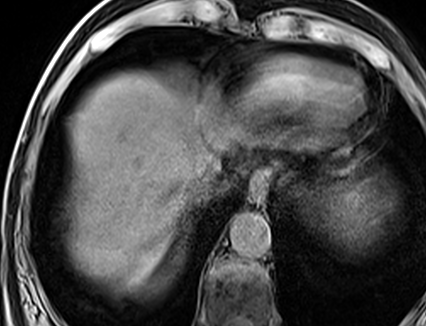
Hepatic MRI with gadolinium, six matched axial images.
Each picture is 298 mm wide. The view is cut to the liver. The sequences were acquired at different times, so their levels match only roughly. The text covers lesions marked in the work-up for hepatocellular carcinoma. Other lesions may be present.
Image 1: Pre-contrast T1 with fat suppression.
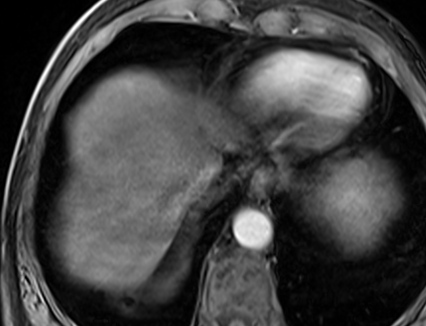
Image 2: T1 fat-sat after contrast, arterial phase.
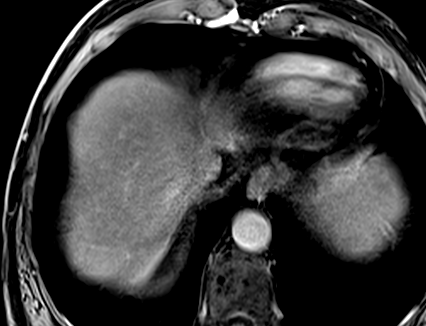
Image 3: Fat-suppressed T1, portal venous phase.
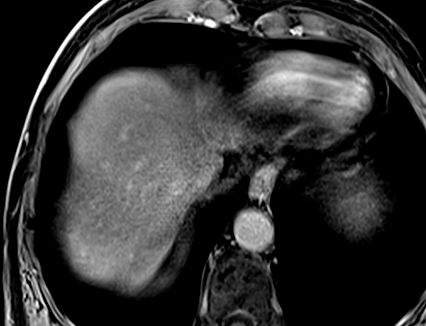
Image 4: Delayed phase T1 with fat suppression.
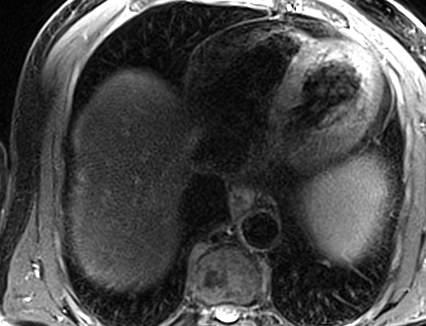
Image 5: Fat-suppressed T2.
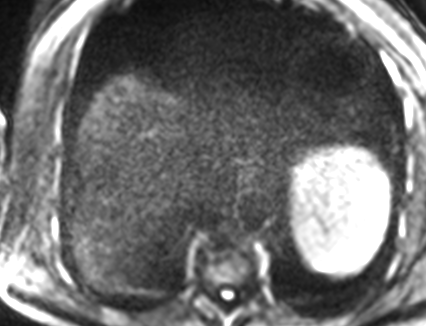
Image 6: DWI at high b-value (b = 800 s/mm²).
- Impression: This patient had no HCC. Known cirrhosis.